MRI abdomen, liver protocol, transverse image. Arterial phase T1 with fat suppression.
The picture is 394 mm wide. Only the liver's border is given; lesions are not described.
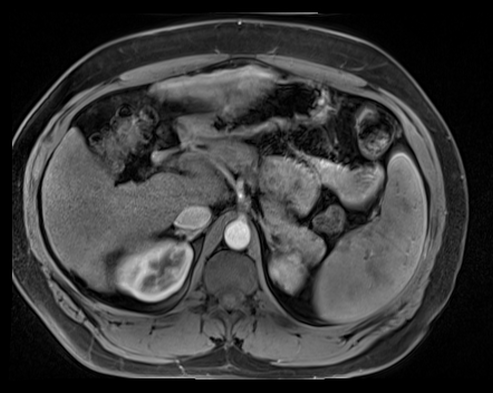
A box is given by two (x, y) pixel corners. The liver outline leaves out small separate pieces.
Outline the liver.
The liver lies within (42, 128)-(228, 290). A separate part of the liver in this plane: (162, 67)-(258, 96).